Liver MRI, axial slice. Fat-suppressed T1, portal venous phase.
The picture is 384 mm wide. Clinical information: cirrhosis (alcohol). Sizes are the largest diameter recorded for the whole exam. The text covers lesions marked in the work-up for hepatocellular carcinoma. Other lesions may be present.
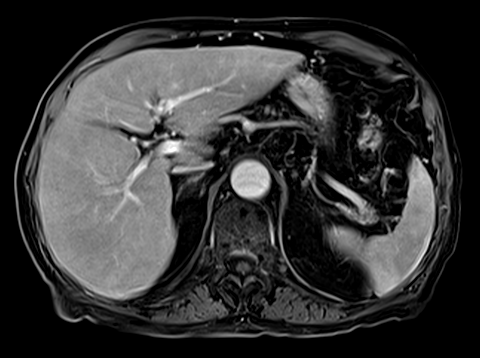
No hepatocellular carcinoma was diagnosed in this patient.